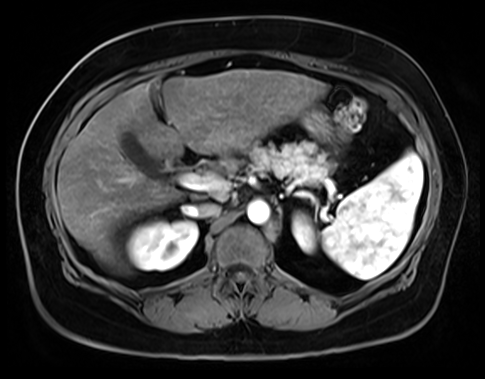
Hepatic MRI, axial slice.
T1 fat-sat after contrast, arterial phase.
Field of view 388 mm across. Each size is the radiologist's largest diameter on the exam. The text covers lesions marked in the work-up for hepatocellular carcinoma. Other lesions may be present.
Conclusion: No hepatocellular carcinoma was diagnosed in this patient. Known cirrhosis.